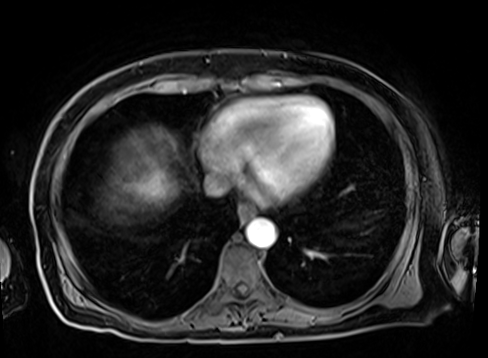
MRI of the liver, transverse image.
T1 fat-sat after contrast, arterial phase.
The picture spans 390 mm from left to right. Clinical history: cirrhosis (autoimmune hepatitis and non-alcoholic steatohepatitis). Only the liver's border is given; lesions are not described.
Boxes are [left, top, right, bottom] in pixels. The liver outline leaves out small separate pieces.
The liver lies within [126, 172, 185, 212].